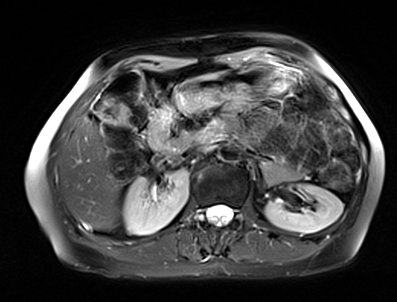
Liver MRI, transverse image.
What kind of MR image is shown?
T2 with fat suppression.
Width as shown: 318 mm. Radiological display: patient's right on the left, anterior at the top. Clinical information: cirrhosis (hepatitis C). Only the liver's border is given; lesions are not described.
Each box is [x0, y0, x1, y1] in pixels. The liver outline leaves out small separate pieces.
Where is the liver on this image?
The liver lies within [62, 118, 119, 229].